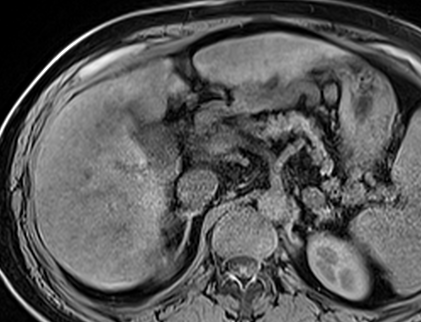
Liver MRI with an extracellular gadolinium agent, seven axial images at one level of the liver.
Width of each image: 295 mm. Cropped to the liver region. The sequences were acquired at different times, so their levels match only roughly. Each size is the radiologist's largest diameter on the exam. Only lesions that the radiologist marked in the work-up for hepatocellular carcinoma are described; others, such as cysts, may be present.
1. Unenhanced T1 fat-sat. The 6 mm segment VI nodule cannot be told from the liver on pre-contrast T1.
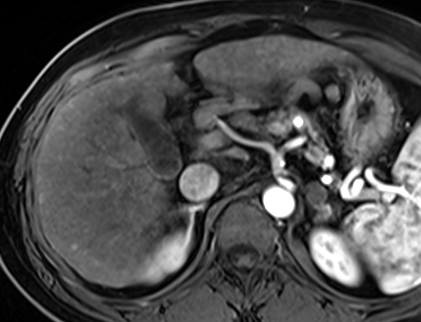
2. Arterial phase T1 with fat suppression. The nodule is hyperenhancing in the arterial phase.
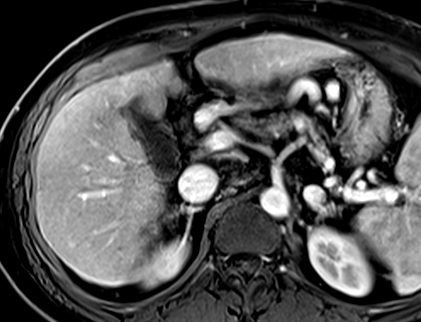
3. T1 fat-sat after contrast, portal venous phase. The nodule remains hyperintense to the liver in the portal venous phase without washout and has no enhancing capsule.
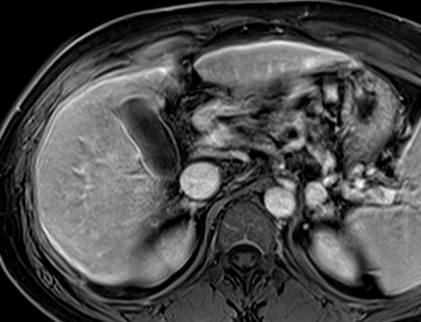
4. Delayed phase T1 with fat suppression. The nodule cannot be told from the liver in the delayed phase.
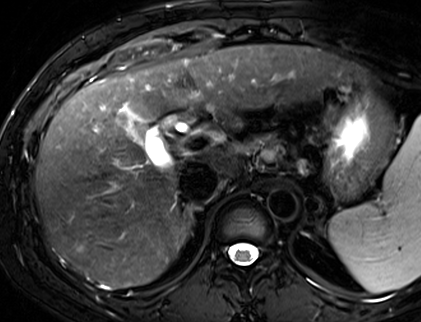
5. T2 fat-sat. The nodule is brighter than the liver on T2.
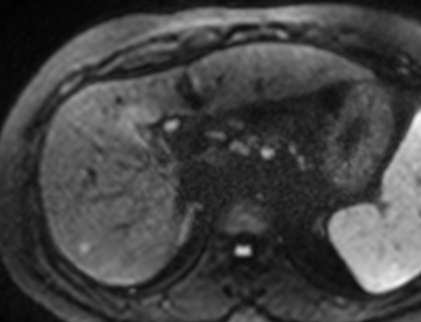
6. Diffusion-weighted, high b-value (b = 800). The nodule has high signal on high b-value diffusion.
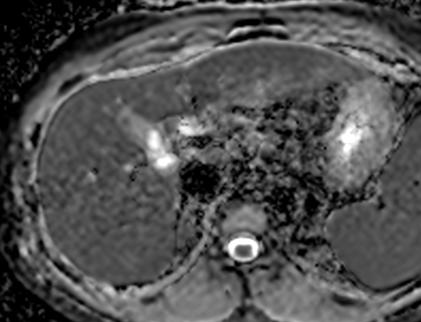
7. Apparent diffusion coefficient map. The nodule cannot be told from the liver on the ADC map.
IMPRESSION: 6 mm nodule in segment VI. LI-RADS category LR-4 (probably HCC). The major features alone give LR-3; ancillary features allow a step up to LR-4. Recorded as a presumed dysplastic nodule; not diagnosed as HCC.